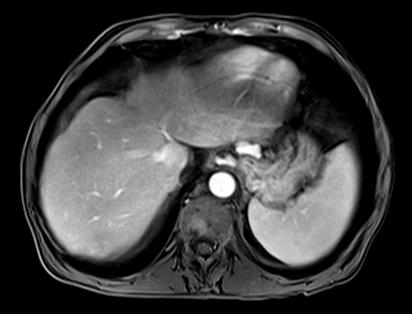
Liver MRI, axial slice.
Portal venous phase T1 with fat suppression.
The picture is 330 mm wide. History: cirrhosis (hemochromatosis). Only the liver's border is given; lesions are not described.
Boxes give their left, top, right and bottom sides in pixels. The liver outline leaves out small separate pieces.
The liver lies within left=43, top=83, right=245, bottom=261.